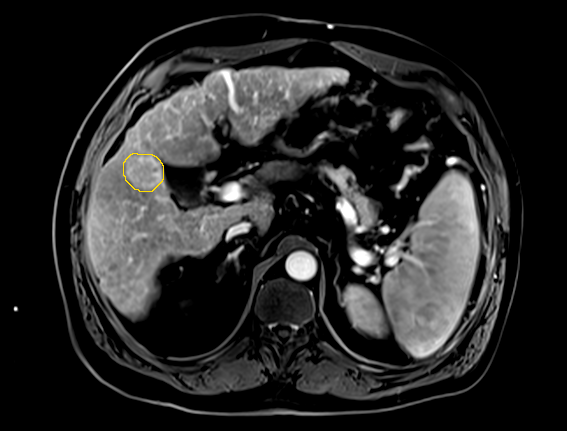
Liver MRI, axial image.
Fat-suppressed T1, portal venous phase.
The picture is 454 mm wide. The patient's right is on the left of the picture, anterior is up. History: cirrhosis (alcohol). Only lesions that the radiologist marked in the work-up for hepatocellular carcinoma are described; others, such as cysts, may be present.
This image shows a lesion of 4.8 cm in segment 5. It is brighter than the liver in the portal venous phase and is bordered by an enhancing capsule. This slice passes off its center. Washout in the portal venous phase was recorded for this lesion but is not obvious on this image.
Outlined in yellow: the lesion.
Reading of the full exam: LR-5, definitely HCC. Biopsy: well differentiated hepatocellular carcinoma.